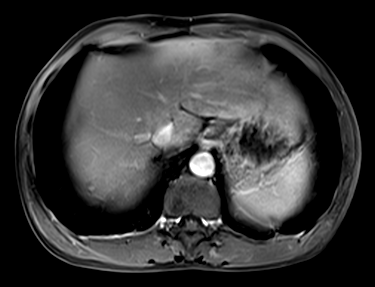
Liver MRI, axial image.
Portal venous phase T1 with fat suppression.
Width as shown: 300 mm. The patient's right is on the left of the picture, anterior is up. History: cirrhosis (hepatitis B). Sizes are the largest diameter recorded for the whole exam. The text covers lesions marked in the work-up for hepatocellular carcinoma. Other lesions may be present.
Description: 10 mm lesion in segment 7. It is darker than the liver in the portal venous phase (washout) and has no enhancing capsule.
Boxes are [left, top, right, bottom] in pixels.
Bounding box of the lesion: [87, 184, 95, 191].
Conclusion: Reading of the full exam: LR-5, definitely HCC. Diagnosed as hepatocellular carcinoma on imaging.